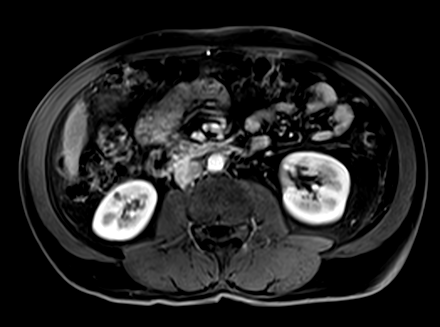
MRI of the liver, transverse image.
Portal venous phase T1 with fat suppression.
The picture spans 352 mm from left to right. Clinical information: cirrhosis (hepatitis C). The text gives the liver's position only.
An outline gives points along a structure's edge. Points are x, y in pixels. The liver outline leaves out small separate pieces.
Liver outline: 82,98 85,100 86,107 88,109 90,127 78,149 78,155 76,157 76,178 74,180 71,177 65,161 64,124 69,116 69,111.